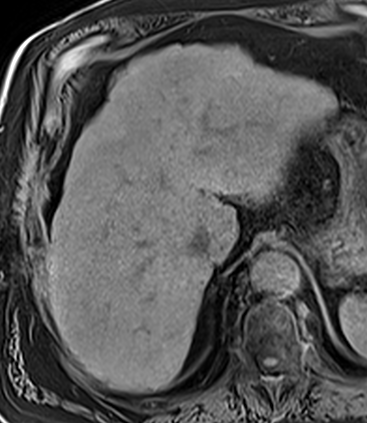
MRI of the liver with extracellular contrast, four axial images at one level of the liver.
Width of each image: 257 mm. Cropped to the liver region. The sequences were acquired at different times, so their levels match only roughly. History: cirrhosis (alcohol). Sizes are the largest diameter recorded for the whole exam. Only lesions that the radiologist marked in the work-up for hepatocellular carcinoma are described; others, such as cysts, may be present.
(1/4) Unenhanced T1 fat-sat.
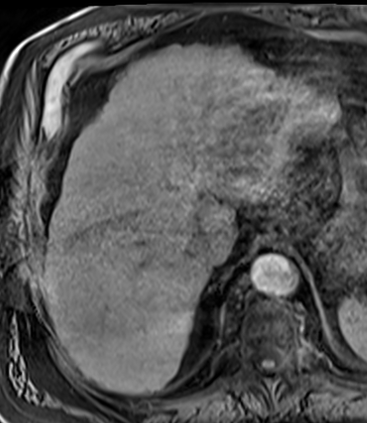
(2/4) T1 fat-sat after contrast, arterial phase.
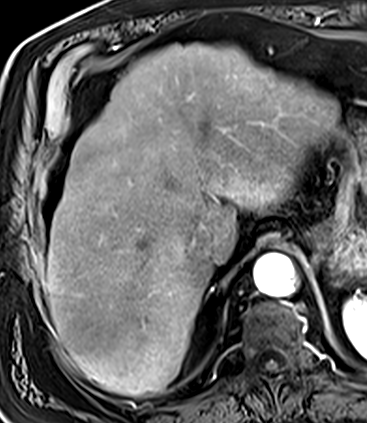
(3/4) T1 fat-sat after contrast, portal venous phase.
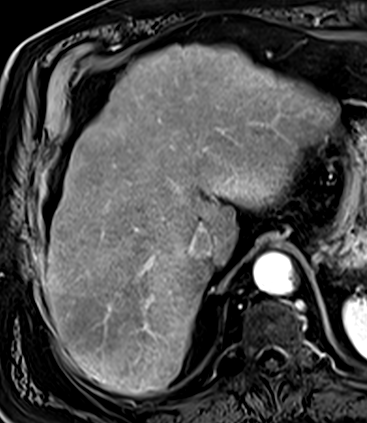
(4/4) Delayed phase T1 with fat suppression.
IMPRESSION: No hepatocellular carcinoma was diagnosed in this patient.